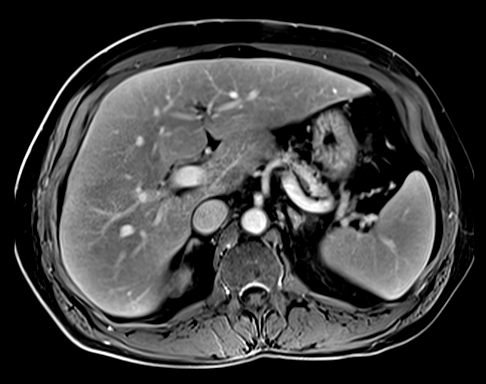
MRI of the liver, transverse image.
Delayed phase T1 with fat suppression.
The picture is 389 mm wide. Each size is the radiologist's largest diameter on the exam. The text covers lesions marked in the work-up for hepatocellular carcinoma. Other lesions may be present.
- Impression: No hepatocellular carcinoma was diagnosed in this patient. The liver is cirrhotic.